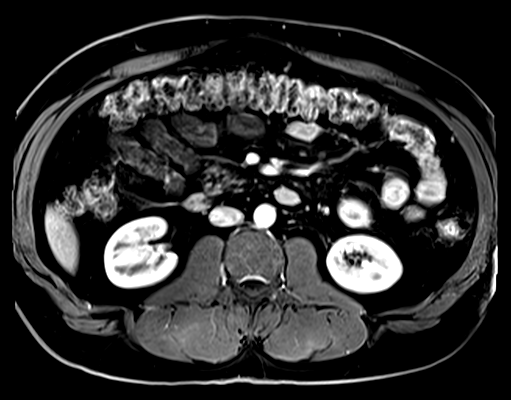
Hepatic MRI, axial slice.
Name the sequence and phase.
Portal venous phase T1 with fat suppression.
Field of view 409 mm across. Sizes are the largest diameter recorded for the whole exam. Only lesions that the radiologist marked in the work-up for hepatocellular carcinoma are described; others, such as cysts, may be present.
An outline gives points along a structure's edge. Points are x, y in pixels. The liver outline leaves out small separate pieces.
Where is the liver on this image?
The liver's border passes through 48,206 53,207 56,214 60,218 64,219 76,234 78,248 76,250 76,267 73,271 60,262 46,231 45,213.